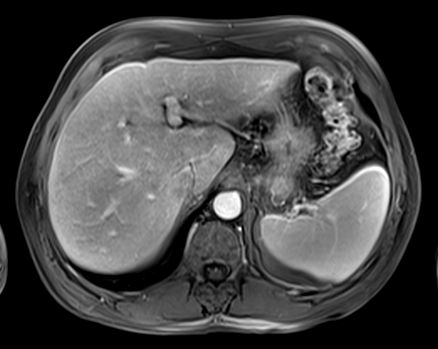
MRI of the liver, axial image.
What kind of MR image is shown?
Fat-suppressed T1, portal venous phase.
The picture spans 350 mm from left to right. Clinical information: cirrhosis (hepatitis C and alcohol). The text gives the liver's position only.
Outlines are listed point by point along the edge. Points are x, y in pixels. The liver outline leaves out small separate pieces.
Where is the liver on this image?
The outline of the liver runs through 153,60 198,63 230,62 232,64 240,62 246,64 282,62 294,65 296,69 261,106 252,110 242,120 213,118 185,110 180,105 176,94 167,91 162,96 160,103 160,116 162,125 169,132 174,133 190,127 195,129 205,127 217,129 232,139 231,152 205,187 195,193 191,190 187,193 175,212 167,235 158,251 150,259 130,269 102,269 89,266 78,261 67,251 52,222 52,171 57,153 64,132 74,114 108,77 124,67 147,65.